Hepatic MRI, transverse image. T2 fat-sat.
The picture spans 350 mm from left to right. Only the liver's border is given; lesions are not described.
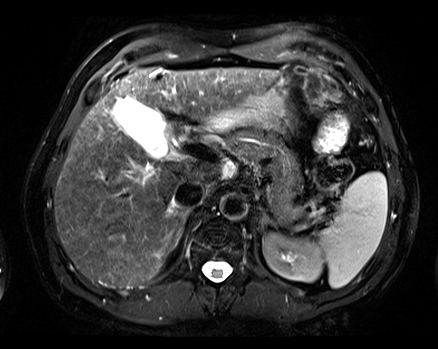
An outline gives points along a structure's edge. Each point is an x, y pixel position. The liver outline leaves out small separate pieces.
Liver outline: (144, 69) (162, 69) (169, 72) (203, 71) (205, 69) (257, 70) (280, 73) (269, 89) (253, 91) (210, 115) (161, 108) (127, 92) (112, 101) (110, 110) (114, 121) (151, 158) (160, 162) (197, 162) (218, 168) (216, 179) (205, 184) (194, 178) (189, 178) (175, 185) (173, 189) (174, 203) (178, 206) (191, 208) (185, 217) (178, 241) (156, 271) (148, 279) (139, 283) (115, 284) (94, 277) (74, 260) (63, 240) (56, 215) (57, 190) (63, 171) (70, 159) (75, 138) (90, 116) (91, 111) (124, 79).